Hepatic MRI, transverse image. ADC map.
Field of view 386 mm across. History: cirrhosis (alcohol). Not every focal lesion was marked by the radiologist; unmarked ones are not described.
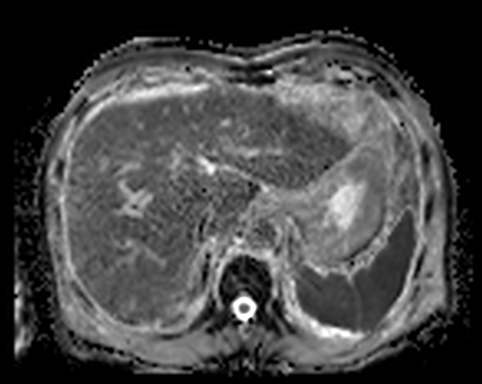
- Impression: No hepatocellular carcinoma was diagnosed in this patient.